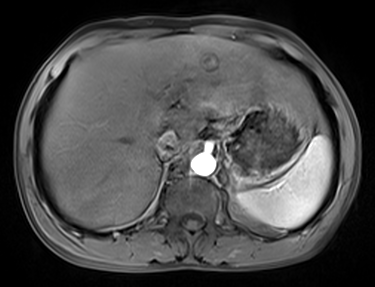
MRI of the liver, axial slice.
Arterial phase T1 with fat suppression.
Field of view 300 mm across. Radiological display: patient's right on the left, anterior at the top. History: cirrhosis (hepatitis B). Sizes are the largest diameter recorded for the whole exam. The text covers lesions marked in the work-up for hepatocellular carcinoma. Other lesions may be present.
- Findings: There is an 18 mm segment II observation. It is about isointense to the liver in the arterial phase. The radiologist also recorded arterial phase hyperenhancement, which is hard to see on this image.
- Impression: With all sequences, the radiologist's category is LI-RADS LR-5. HCC by imaging criteria.